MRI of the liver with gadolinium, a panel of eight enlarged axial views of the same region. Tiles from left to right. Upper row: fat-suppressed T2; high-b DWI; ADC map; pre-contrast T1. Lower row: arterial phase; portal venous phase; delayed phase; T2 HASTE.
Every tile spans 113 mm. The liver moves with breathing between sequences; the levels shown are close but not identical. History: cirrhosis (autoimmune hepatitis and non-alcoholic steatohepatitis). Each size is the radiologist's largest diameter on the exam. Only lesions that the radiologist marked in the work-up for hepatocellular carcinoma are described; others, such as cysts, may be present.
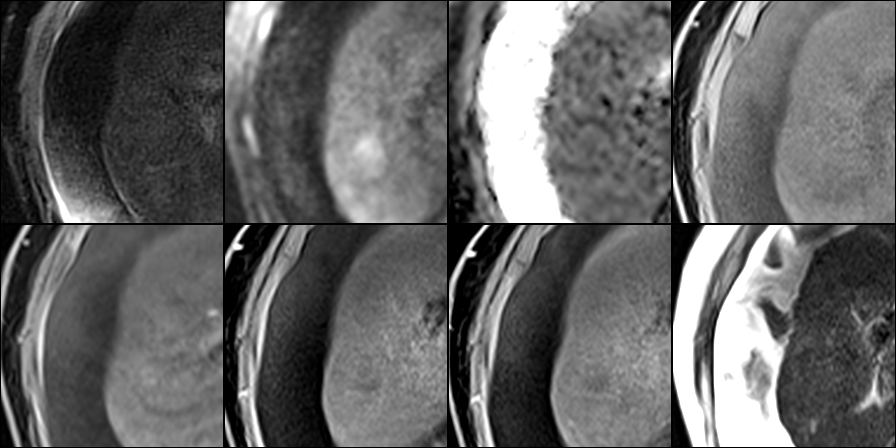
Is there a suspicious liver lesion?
This image shows a 1.5 cm segment VI nodule. It is brighter than the liver on high b-value diffusion. It is visible on the ADC map. It is hyperenhancing in the arterial phase. It is darker than the liver in the portal venous phase (washout) and shows no capsule. It washes out in the delayed phase. It is not visible on T2 or on pre-contrast T1.
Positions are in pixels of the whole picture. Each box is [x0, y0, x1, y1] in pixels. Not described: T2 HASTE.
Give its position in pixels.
On the ADC map tile, the nodule lies within [580, 132, 602, 155].
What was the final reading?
1.5 cm nodule in segment VI. Major LI-RADS features recorded: arterial phase hyperenhancement and washout. LR-5, definitely HCC. HCC by imaging criteria.